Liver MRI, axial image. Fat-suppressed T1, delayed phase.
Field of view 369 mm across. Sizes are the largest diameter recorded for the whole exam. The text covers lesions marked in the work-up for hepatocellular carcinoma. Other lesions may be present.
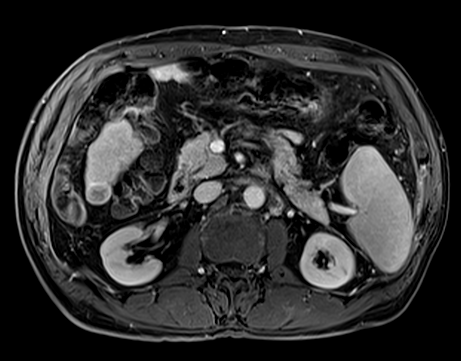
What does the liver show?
Nodule of 23 mm in segment 6. It is darker than the liver in the delayed phase (washout). The radiologist also recorded an enhancing capsule in the delayed phase.
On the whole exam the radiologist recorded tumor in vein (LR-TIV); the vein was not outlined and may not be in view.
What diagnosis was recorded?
Recorded diagnosis: HCC.